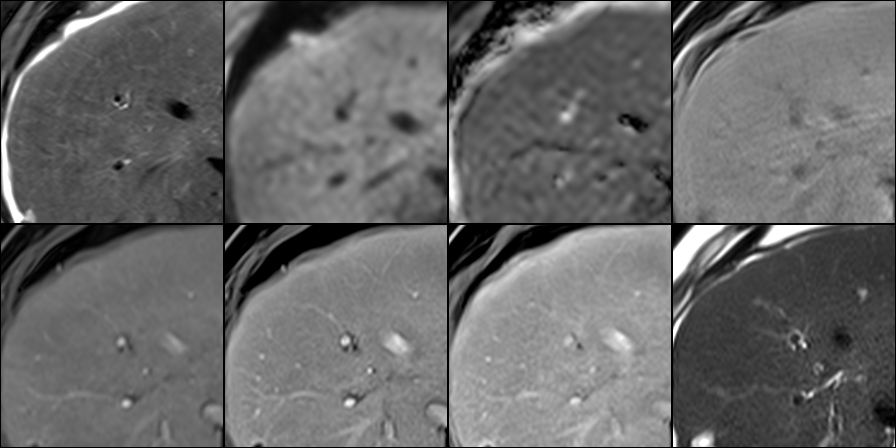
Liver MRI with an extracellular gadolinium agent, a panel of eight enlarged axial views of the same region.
Top row, left to right: fat-suppressed T2; high-b DWI; ADC map; pre-contrast T1. Bottom row: early post-contrast T1; portal venous phase; delayed phase; T2 HASTE.
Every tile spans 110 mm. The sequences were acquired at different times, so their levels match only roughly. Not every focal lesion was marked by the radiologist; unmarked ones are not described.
No hepatocellular carcinoma was diagnosed in this patient. Background: cirrhosis.